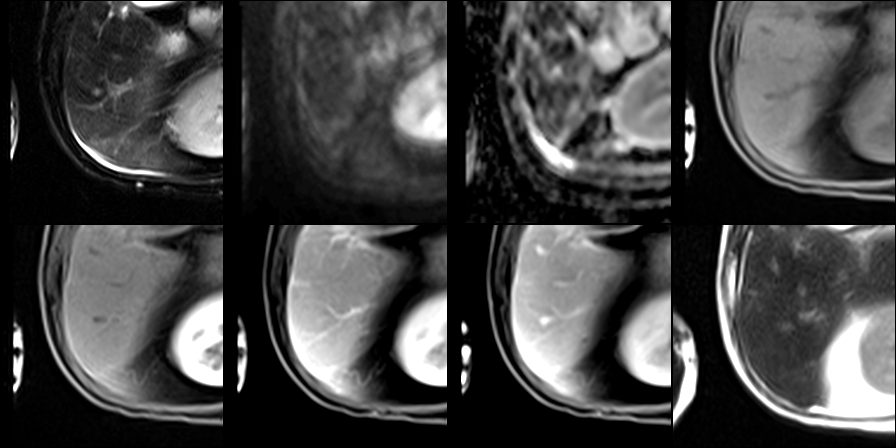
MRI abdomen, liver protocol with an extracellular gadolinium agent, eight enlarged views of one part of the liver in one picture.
Top row, left to right: fat-suppressed T2; high-b DWI; ADC map; pre-contrast T1. Bottom row: arterial phase; portal venous phase; delayed phase; T2 HASTE.
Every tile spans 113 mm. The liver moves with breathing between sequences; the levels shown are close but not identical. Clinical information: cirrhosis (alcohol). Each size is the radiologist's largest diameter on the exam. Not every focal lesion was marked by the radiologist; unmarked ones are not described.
Summary: No hepatocellular carcinoma was diagnosed in this patient.